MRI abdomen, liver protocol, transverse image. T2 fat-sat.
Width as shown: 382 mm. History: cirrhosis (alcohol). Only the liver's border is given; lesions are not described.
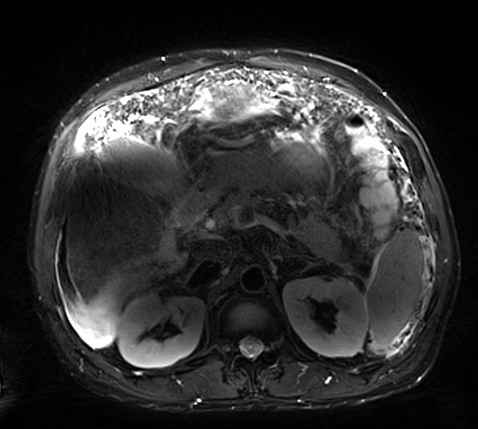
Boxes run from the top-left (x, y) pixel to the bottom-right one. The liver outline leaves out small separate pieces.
The liver lies within (71, 163) to (159, 300). A separate part of the liver in this plane: (213, 86) to (251, 115).